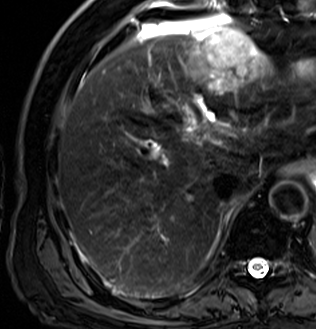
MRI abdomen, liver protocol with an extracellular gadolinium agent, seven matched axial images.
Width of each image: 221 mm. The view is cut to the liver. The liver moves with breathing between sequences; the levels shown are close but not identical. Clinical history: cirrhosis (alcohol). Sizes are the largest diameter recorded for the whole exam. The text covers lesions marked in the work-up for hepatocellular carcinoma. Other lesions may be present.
(1/7) Fat-suppressed T2. A 62 mm observation in segments II and III is brighter than the liver on T2.
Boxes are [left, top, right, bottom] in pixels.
Bounding box of the observation: [190, 29, 265, 91].
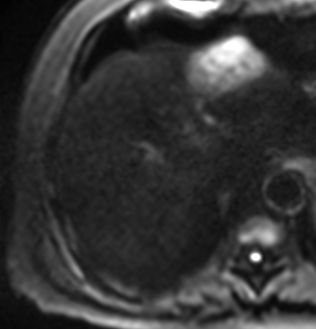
(2/7) Diffusion-weighted, high b-value (b = 600). The observation is markedly hyperintense on high b-value diffusion. Position of the observation: [186, 36, 264, 99].
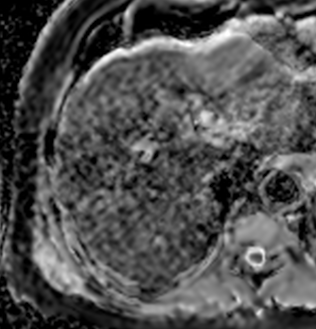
(3/7) Apparent diffusion coefficient map. The observation can be seen on the ADC map. The observation lies within [197, 38, 270, 88].
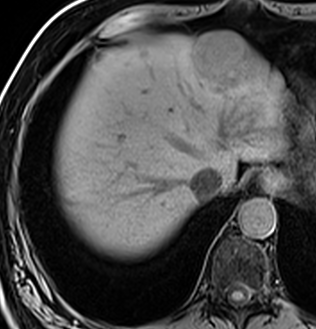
(4/7) Unenhanced T1 fat-sat. The observation is hypointense on pre-contrast T1. The observation lies within [194, 31, 261, 80].
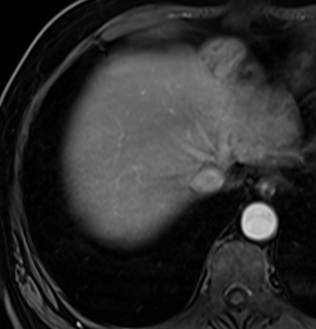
(5/7) Arterial phase T1 with fat suppression. The observation is darker than the liver in the arterial phase. The observation lies within [199, 37, 260, 85].
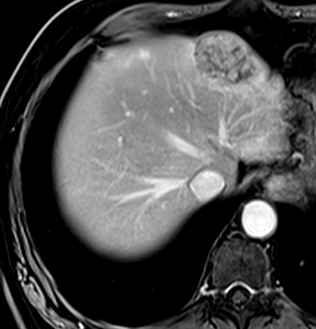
(6/7) Fat-suppressed T1, portal venous phase. The observation shows washout in the portal venous phase. Bounding box of the observation: [195, 33, 262, 81].
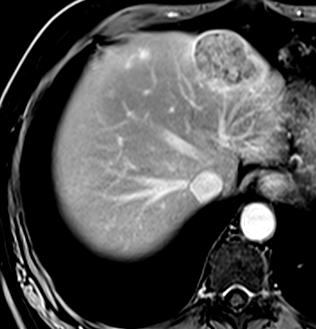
(7/7) Delayed phase T1 with fat suppression. The observation is darker than the liver in the delayed phase (washout). The observation lies within [195, 36, 262, 84].
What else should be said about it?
An enhancing capsule was recorded for this lesion. Arterial phase hyperenhancement was recorded for this lesion but is not obvious on these images. It is cut away from its widest part on these views.
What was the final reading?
Observation of 62 mm in segments II and III. Major features: arterial phase hyperenhancement, washout and an enhancing capsule. Also recorded: mosaic architecture and necrosis. LI-RADS category LR-5 (definitely HCC). HCC by imaging criteria.